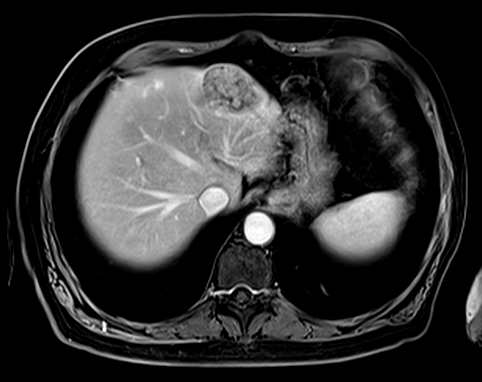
Hepatic MRI, axial slice.
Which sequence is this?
Portal venous phase T1 with fat suppression.
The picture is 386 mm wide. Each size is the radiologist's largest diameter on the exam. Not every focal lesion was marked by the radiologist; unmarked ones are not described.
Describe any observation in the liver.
An observation of 62 mm in segments 2 and 3 is seen. It shows washout in the portal venous phase. An enhancing capsule in the portal venous phase was recorded for this lesion.
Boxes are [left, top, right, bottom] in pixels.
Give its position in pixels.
Bounding box of the observation: [202, 64, 263, 113].